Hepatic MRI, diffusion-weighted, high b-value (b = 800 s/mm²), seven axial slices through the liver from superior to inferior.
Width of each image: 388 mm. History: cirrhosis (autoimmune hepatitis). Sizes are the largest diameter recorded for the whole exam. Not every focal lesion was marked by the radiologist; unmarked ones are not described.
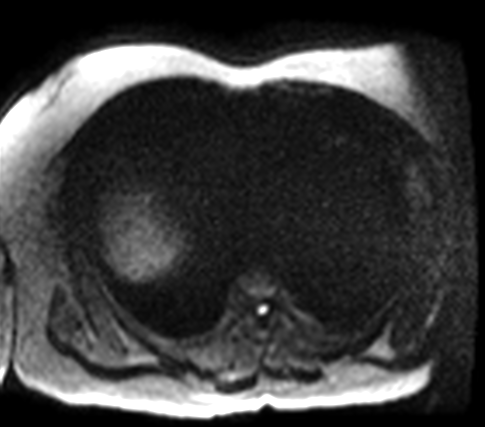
Image 1
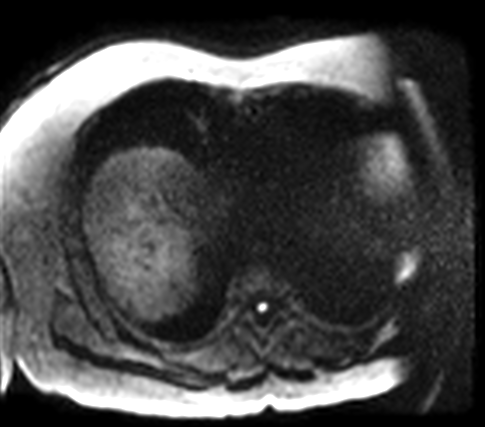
Image 2
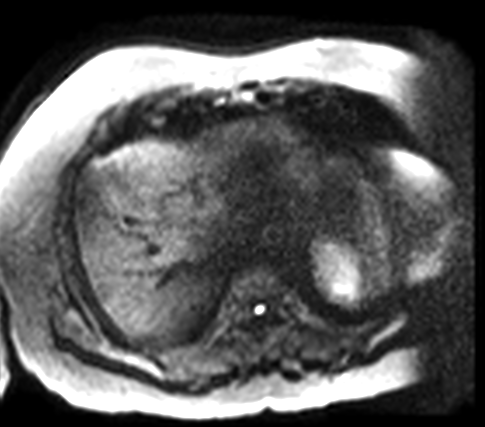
Image 3
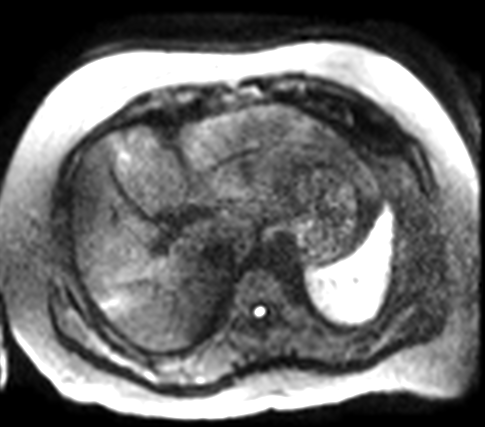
Image 4
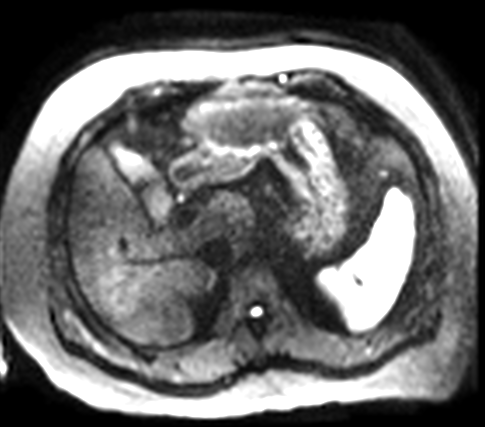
Image 5
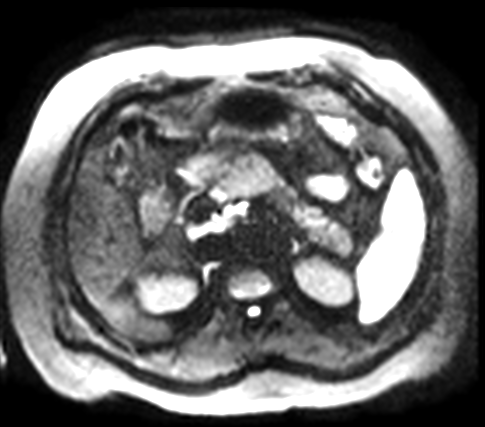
Image 6
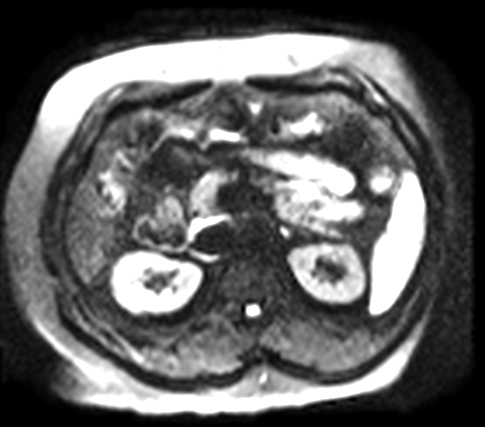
Image 7
This patient had no HCC.